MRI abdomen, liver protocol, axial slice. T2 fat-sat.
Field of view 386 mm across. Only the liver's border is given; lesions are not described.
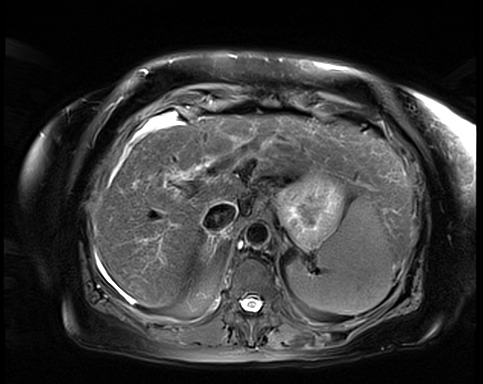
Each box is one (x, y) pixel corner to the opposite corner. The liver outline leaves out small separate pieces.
The liver lies within (100, 118) to (411, 303).